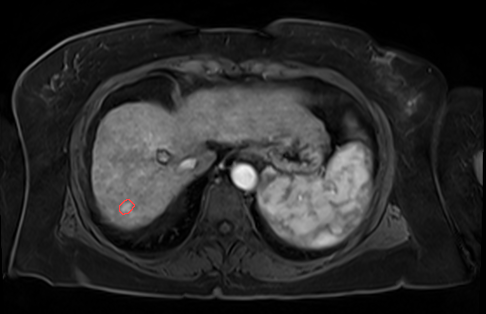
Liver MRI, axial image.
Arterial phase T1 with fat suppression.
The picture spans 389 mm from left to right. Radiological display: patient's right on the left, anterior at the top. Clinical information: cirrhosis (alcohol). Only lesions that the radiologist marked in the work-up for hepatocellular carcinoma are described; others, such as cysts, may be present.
Description: This image shows an 11 mm segment VIII lesion. It shows arterial phase hyperenhancement.
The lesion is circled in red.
IMPRESSION: Reading of the full exam: LR-3 (intermediate probability of malignancy). The radiologist's working diagnosis was a dysplastic nodule.